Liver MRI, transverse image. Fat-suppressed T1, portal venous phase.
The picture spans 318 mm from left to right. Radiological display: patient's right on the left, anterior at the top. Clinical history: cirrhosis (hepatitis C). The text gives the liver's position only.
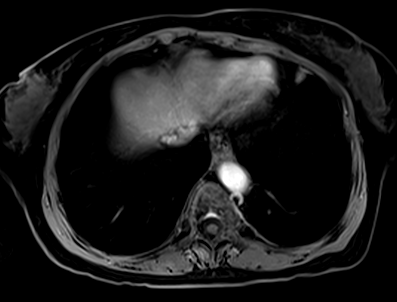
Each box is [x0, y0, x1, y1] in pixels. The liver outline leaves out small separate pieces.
Bounding box of the liver: [112, 52, 275, 156].